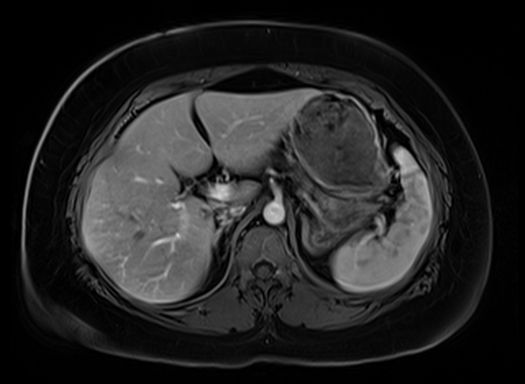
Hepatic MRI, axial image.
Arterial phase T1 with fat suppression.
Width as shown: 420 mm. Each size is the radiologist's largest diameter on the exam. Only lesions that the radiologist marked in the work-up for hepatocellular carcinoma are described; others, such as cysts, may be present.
Findings: There is a 14 mm lesion in segment 5. It is darker than the liver in the arterial phase.
Impression: With all sequences, the radiologist's category is LI-RADS category LR-2 (probably benign). Final label: hemangioma.